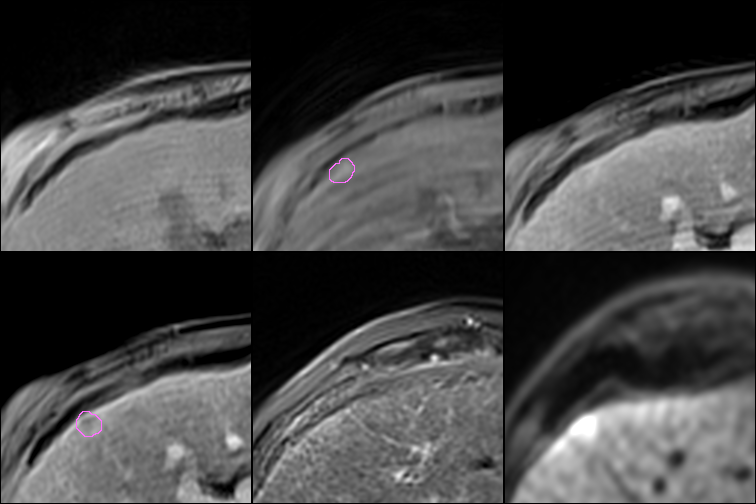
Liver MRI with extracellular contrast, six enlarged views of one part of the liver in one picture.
Top row, left to right: pre-contrast T1; arterial phase; portal venous phase. Bottom row: delayed phase; fat-suppressed T2; high-b DWI.
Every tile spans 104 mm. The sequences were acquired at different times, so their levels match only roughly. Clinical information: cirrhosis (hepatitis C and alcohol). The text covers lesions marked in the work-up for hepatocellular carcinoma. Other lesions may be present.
There is an 11 mm lesion in segment 5. It enhances more than the liver in the arterial phase. It is about isointense to the liver in the delayed phase and is bordered by an enhancing capsule. It cannot be told from the liver on pre-contrast T1, in the portal venous phase or on T2. The radiologist also recorded washout in the delayed phase, which is at most subtle on these views.
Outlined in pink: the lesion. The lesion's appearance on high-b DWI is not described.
Major features: arterial phase hyperenhancement, washout and an enhancing capsule. LR-5 (definitely HCC). Diagnosed as hepatocellular carcinoma on imaging.